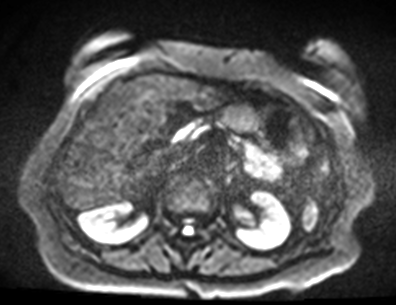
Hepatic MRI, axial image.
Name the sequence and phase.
DWI at high b-value (b = 800).
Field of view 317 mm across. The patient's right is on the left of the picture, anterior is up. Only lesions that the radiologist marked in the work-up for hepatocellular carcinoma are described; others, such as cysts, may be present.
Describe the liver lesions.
This image shows a lesion of 3.2 cm in the liver. It is visible on high b-value diffusion.
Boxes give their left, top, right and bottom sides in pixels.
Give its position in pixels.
Position of the lesion: left=223, top=103, right=256, bottom=131.
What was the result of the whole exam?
Reading of the full exam: LI-RADS category LR-5 (definitely HCC). Biopsy showed moderately differentiated hepatocellular carcinoma.